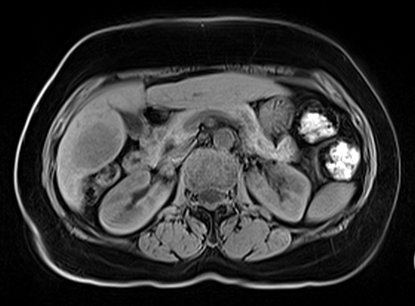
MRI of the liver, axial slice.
Fat-suppressed T1 before contrast.
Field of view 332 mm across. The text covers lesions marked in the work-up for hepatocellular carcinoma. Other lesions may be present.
Findings: 47 mm observation in segment V. It is hypointense on pre-contrast T1.
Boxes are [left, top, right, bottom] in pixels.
Position of the observation: [72, 124, 122, 169].